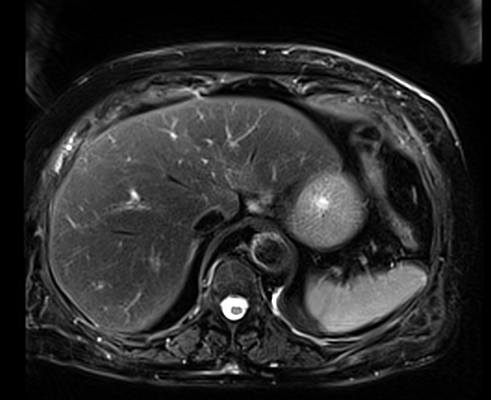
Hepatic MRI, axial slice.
Fat-suppressed T2.
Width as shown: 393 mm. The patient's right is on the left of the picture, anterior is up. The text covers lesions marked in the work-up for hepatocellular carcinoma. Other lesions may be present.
{"findings": "16 mm lesion in segment 7. It is slightly brighter than the liver on T2. It is cut away from its widest part here.", "impression": "On the whole exam it was read as LI-RADS LR-5. Diagnosed as hepatocellular carcinoma on imaging."}